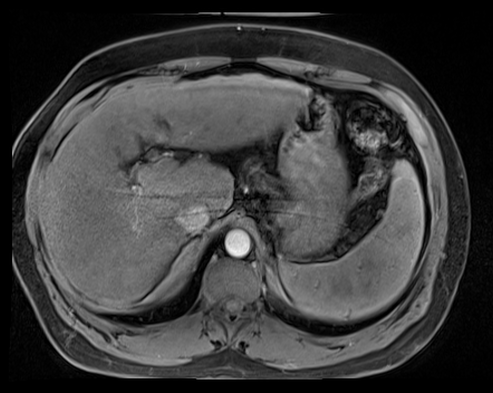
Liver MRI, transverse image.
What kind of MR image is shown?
Arterial phase T1 with fat suppression.
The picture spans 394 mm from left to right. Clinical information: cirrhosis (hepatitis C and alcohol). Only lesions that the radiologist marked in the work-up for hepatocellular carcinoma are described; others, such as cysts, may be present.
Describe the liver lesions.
There is a segment 8 lesion. It is brighter than the liver in the arterial phase. It is cut away from its widest part here.
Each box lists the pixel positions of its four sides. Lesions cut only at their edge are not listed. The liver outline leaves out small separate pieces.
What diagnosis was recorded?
Reading of the full exam: LR-5, definitely HCC. HCC by imaging criteria.
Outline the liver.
Bounding box of the liver: left=42, top=77, right=306, bottom=304.